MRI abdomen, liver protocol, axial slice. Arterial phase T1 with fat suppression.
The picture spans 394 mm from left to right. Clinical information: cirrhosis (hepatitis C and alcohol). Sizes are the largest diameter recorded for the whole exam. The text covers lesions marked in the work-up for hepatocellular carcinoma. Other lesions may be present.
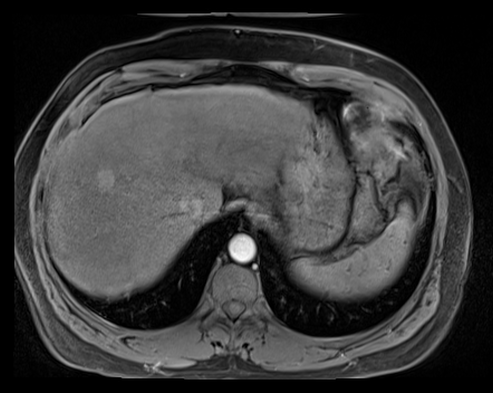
FINDINGS: Observation in segment 8. It enhances more than the liver in the arterial phase. This slice passes off its center.
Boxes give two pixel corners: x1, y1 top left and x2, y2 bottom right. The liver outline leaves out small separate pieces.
Bounding box of the observation: x1=97 y1=171 x2=112 y2=188.
The liver lies within x1=41 y1=84 x2=311 y2=299.